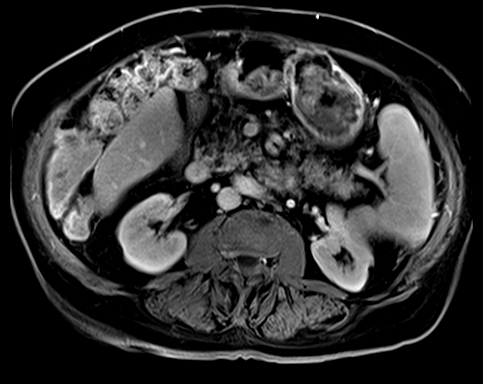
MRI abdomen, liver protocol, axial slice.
Fat-suppressed T1, portal venous phase.
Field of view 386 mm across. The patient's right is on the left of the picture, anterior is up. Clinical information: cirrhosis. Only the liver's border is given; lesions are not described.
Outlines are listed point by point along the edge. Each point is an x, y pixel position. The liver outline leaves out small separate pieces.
Liver outline: 163,90 169,90 174,100 175,117 181,130 180,136 171,151 158,164 150,171 129,183 114,198 111,205 107,208 101,204 98,193 98,172 103,154 115,137 136,117 148,102.